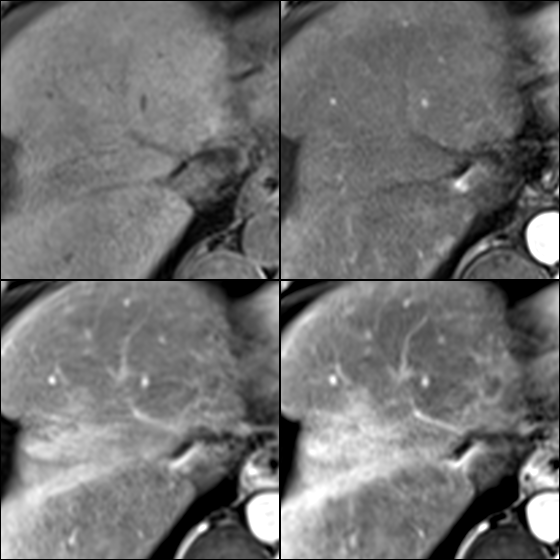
MRI of the liver with an extracellular gadolinium agent, a panel of four enlarged axial views of the same region.
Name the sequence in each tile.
Top row, left to right: pre-contrast T1; arterial phase. Bottom row: portal venous phase; delayed phase.
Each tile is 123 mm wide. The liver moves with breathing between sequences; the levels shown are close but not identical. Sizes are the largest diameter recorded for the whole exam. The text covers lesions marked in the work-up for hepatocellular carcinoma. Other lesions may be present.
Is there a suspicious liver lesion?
No hepatocellular carcinoma was diagnosed in this patient. Background: cirrhosis.